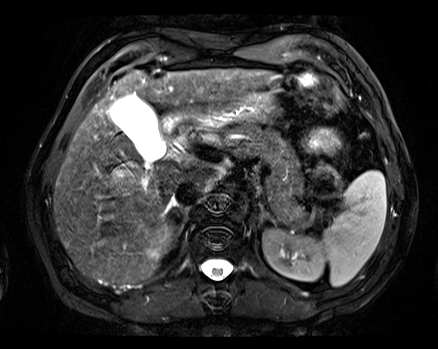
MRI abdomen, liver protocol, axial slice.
T2 with fat suppression.
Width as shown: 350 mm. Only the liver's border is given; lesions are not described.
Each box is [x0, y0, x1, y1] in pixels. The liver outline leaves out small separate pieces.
The liver lies within [57, 71, 270, 281].